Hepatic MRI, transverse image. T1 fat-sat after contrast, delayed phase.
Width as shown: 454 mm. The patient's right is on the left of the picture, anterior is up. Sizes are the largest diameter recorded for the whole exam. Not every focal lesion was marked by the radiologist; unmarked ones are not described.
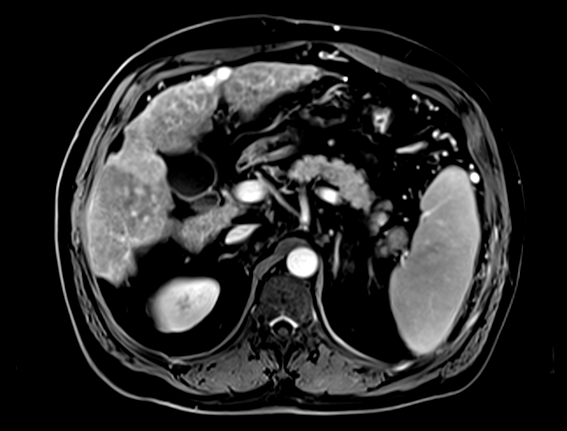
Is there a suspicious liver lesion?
4.8 cm mass in segment 5. It is brighter than the liver in the delayed phase. The radiologist also recorded an enhancing capsule in the delayed phase. Washout in the delayed phase was recorded for this lesion but is not obvious on this image.
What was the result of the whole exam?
On the whole exam it was read as LR-5 (definitely HCC). Tissue diagnosis: well differentiated HCC.